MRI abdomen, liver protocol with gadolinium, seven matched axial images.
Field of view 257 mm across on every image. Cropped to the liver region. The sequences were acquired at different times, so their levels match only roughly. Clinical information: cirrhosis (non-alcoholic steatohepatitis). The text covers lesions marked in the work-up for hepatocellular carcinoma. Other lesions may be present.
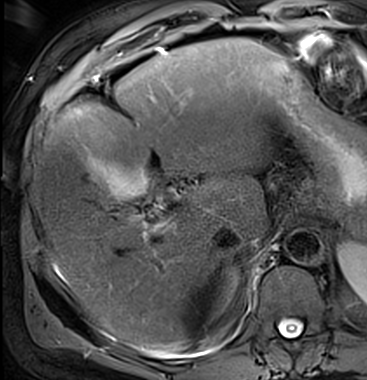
1. T2 with fat suppression. A 32 mm segment IV lesion is slightly brighter than the liver on T2.
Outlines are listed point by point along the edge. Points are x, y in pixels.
Outline of the lesion in segment IV: 89,117 100,119 113,126 122,143 120,149 116,153 109,153 100,149 88,135.
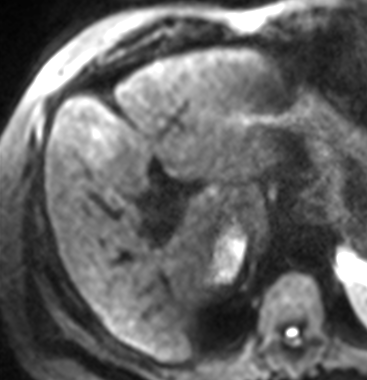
2. Diffusion-weighted, high b-value (b = 800 s/mm²). The lesion in segment IV is slightly brighter than the liver on high b-value diffusion. The outline of the lesion in segment IV runs through 92,124 113,126 120,146 120,152 113,159 104,157 93,145 93,137 91,135.
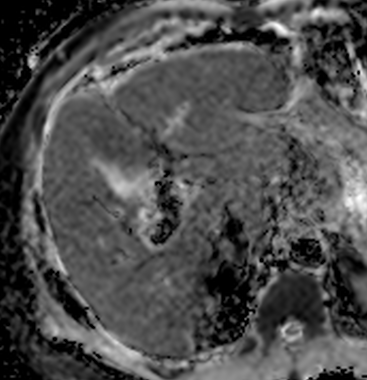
3. Apparent diffusion coefficient map. The lesion in segment IV is dark on the ADC map. Outline of the lesion in segment IV: 94,126 100,126 107,131 114,148 113,159 111,157 102,157 91,141 87,133 89,129.
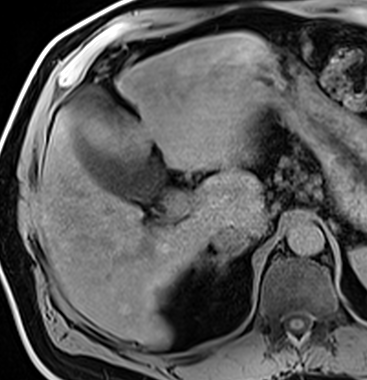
4. Unenhanced T1 fat-sat. The lesion in segment IV has nearly the same signal as the liver on pre-contrast T1. The outline of the lesion in segment IV runs through 91,121 99,121 103,123 113,136 115,140 115,153 113,155 103,153 94,148 88,142 86,129.
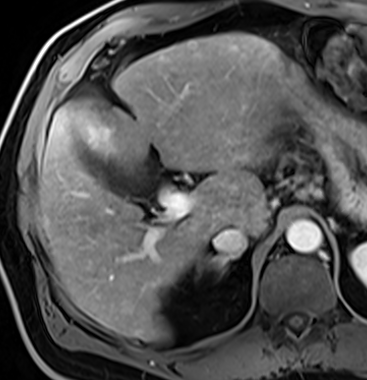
5. Arterial phase T1 with fat suppression. The lesion in segment IV is hyperenhancing in the arterial phase. The outline of the lesion in segment IV runs through 90,126 108,128 108,141 110,147 107,159 101,158 92,150 91,145 89,144.
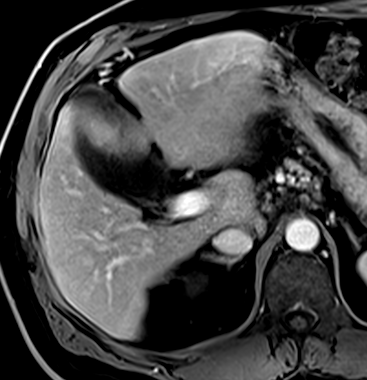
6. Fat-suppressed T1, portal venous phase. The lesion in segment IV remains hyperintense to the liver in the portal venous phase without washout. Outline of the lesion in segment IV: 94,119 112,129 114,134 114,145 110,151 102,149 89,137 89,127.
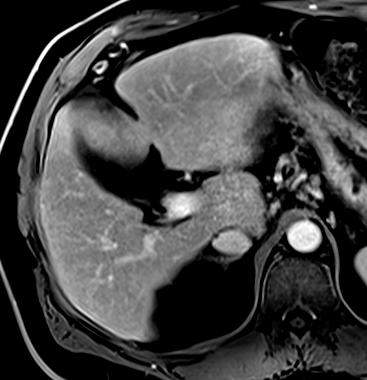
7. Delayed phase T1 with fat suppression. The lesion in segment IV has nearly the same signal as the liver in the delayed phase. The outline of the lesion in segment IV runs through 106,125 109,126 114,133 113,145 93,146 92,138.
Description: An enhancing capsule in the delayed phase was recorded for this lesion. Washout in the delayed phase was recorded for this lesion and is subtle at most on these images.
Impression: 32 mm segment IV lesion. LR-5 (definitely HCC). Diagnosed as hepatocellular carcinoma on imaging. A further lesion of 21 mm in segment VI is also in view (LR-3, presumed dysplastic nodule).